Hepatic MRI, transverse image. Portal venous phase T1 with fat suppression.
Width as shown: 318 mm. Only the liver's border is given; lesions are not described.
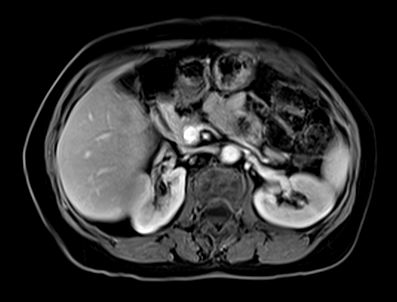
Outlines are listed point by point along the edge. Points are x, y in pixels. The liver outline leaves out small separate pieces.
Liver outline: (132, 60) (137, 62) (129, 71) (119, 74) (114, 79) (113, 85) (137, 108) (144, 117) (149, 131) (154, 136) (154, 146) (150, 150) (144, 165) (138, 172) (147, 179) (147, 185) (144, 193) (127, 214) (112, 220) (101, 220) (99, 218) (89, 217) (74, 202) (63, 177) (59, 157) (59, 147) (66, 126) (81, 99) (104, 75).